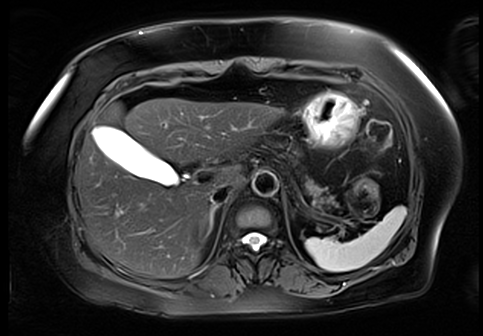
MRI of the liver, transverse image.
T2 fat-sat.
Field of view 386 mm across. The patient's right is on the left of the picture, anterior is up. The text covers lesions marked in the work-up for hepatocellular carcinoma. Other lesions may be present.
- Impression: No HCC was found on this exam. Chronic liver disease without cirrhosis.
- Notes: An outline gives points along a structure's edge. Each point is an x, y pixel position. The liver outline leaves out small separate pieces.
The outline of the liver runs through 88,135 100,155 116,169 134,179 153,183 161,188 178,189 183,185 202,185 209,182 214,177 214,173 220,168 234,165 240,165 242,167 242,176 245,180 231,197 229,197 232,187 231,184 223,184 210,194 210,208 205,216 204,226 202,228 202,243 204,245 204,249 199,260 189,270 181,275 143,274 140,271 136,271 113,261 113,259 101,249 87,223 86,216 84,214 83,200 78,188 80,159 83,153 83,145. A separate part of the liver in this plane: 156,99 177,99 179,101 193,102 196,104 254,104 257,106 281,109 283,110 283,113 272,121 239,153 225,156 223,158 211,159 209,161 176,162 164,158 141,138 131,133 125,126 125,118 130,112 136,107. Another part of it: 117,102 120,102 124,108 121,126 117,126 114,123 99,123 98,120 100,116.